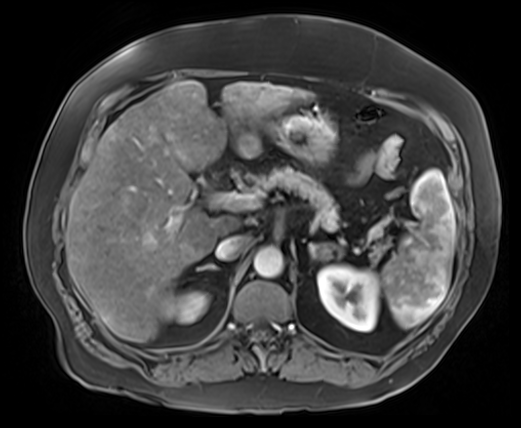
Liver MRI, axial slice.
Fat-suppressed T1, arterial phase.
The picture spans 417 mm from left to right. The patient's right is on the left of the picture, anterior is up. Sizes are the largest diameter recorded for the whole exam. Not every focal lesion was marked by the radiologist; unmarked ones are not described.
Description: 1.7 cm observation in segment 6. It is hyperenhancing in the arterial phase. There is an observation of 2.5 cm in segment 3. It is hyperenhancing in the arterial phase.
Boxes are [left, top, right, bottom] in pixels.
The observation in segment 6 lies within [143, 232, 156, 249]. The observation in segment 3 lies within [238, 134, 259, 157].
Impression: Whole exam. The observation in segment 6: LR-5, HCC by imaging. The observation in segment 3: LR-5, HCC by imaging.